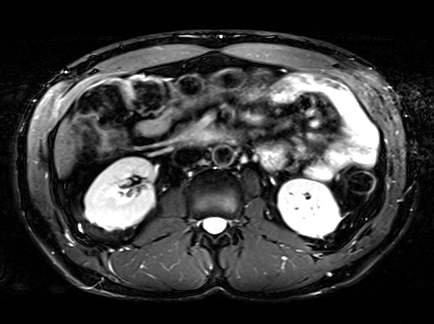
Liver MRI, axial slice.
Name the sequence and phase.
Fat-suppressed T2.
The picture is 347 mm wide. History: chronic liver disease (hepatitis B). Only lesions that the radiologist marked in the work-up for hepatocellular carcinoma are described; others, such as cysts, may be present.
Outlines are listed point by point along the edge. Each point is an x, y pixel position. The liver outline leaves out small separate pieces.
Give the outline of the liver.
The liver's border passes through 66,119 74,138 74,154 69,169 62,174 59,172 56,160 56,142 62,123.